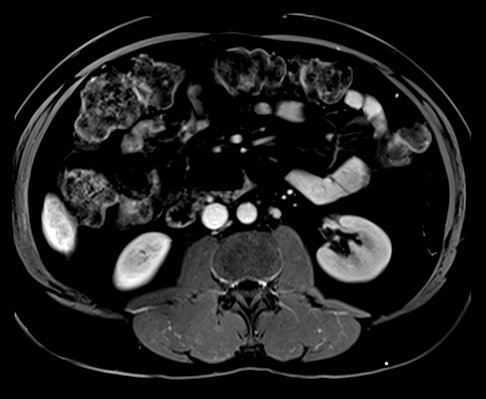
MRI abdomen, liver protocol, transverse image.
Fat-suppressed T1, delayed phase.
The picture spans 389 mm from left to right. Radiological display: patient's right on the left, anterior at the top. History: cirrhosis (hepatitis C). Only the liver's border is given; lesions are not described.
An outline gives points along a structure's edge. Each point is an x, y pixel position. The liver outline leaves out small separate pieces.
The outline of the liver runs through 49,194 58,203 58,207 62,215 77,231 76,248 74,250 59,250 50,242 44,230 43,215.